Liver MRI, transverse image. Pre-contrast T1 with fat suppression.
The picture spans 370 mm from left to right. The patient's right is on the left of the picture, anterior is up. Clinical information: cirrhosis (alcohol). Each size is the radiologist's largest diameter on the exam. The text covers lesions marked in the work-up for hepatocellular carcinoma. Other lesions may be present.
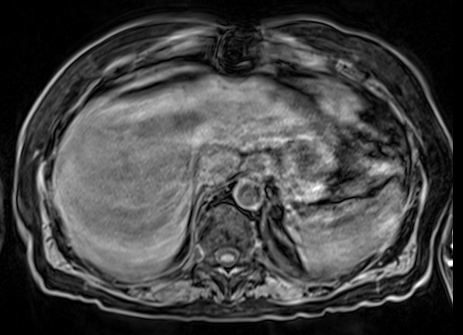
This image shows a lesion in segments 2 and 4. It is brighter than the liver on pre-contrast T1.
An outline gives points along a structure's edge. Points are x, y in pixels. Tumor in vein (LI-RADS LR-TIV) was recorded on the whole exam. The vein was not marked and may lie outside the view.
The outline of the lesion runs through 198,123 209,123 219,127 222,133 222,141 221,146 215,155 208,153 194,153 191,150 190,131 192,127. Biopsy showed well differentiated hepatocellular carcinoma.